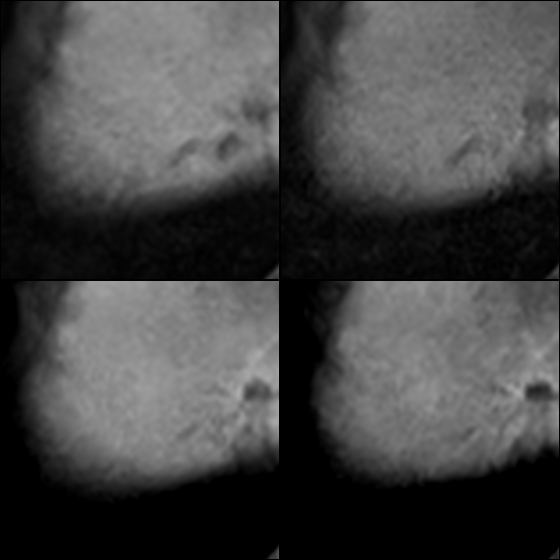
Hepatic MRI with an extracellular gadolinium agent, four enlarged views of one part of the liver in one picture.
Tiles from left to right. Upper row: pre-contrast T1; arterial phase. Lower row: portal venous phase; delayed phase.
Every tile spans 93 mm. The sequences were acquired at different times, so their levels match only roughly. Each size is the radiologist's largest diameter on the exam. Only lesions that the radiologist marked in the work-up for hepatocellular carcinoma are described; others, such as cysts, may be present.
Impression: No hepatocellular carcinoma was diagnosed in this patient. The liver is cirrhotic.